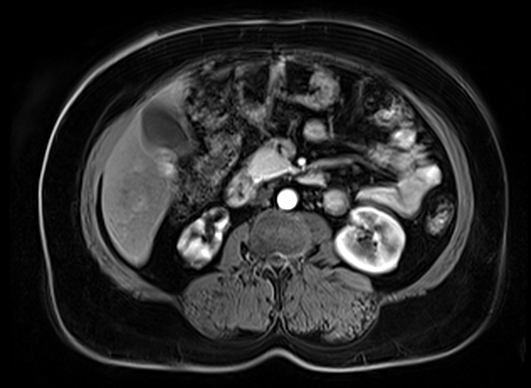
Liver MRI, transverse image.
Fat-suppressed T1, arterial phase.
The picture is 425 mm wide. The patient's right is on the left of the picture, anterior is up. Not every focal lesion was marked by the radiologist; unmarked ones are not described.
An 18 mm segment 5 lesion is seen. It shows arterial phase hyperenhancement.
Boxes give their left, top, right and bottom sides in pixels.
Bounding box of the lesion: left=158, top=163, right=174, bottom=177.